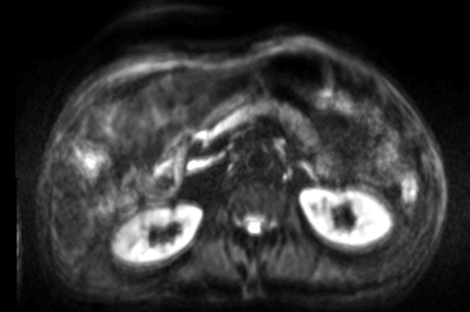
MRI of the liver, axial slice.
DWI at high b-value (b = 800).
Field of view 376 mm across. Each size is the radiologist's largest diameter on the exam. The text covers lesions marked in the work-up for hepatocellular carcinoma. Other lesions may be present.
Conclusion: No HCC was found on this exam. The liver is cirrhotic.